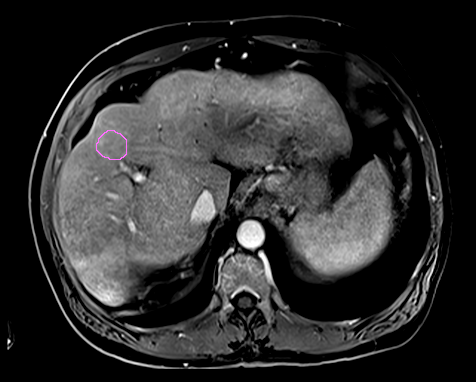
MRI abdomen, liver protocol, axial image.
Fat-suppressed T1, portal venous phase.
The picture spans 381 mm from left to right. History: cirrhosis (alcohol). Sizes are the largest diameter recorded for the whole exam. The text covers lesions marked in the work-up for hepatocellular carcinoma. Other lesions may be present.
FINDINGS: A 2.8 cm lesion in segment VIII is seen. It shows no washout in the portal venous phase and is bordered by an enhancing capsule. It is cut away from its widest part here.
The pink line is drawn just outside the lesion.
IMPRESSION: With all sequences, the radiologist's category is LI-RADS LR-5. Diagnosed as hepatocellular carcinoma on imaging.